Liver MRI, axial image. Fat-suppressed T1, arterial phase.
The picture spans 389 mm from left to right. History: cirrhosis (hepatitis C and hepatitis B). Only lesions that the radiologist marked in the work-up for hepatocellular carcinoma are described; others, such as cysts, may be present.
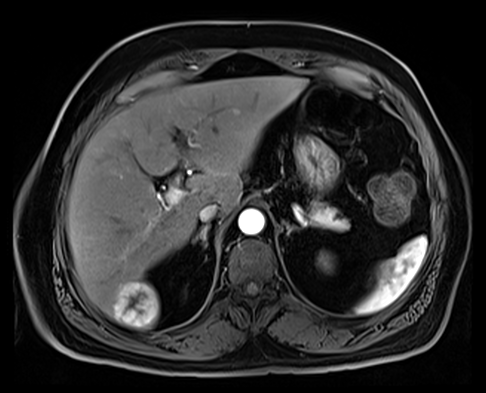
Description: Observation of 50 mm in segments 6 and 7. It is hyperenhancing in the arterial phase.
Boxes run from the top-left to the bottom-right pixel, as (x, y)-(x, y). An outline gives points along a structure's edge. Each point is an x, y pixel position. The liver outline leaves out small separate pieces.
Bounding box of the observation: (114, 283)-(157, 327).
Summary: Reading of the full exam: LI-RADS LR-5. HCC by imaging criteria.
The liver's border passes through (279, 78) (303, 80) (304, 85) (291, 100) (274, 112) (264, 123) (251, 157) (236, 174) (238, 187) (230, 204) (224, 209) (224, 205) (218, 199) (211, 199) (198, 207) (195, 213) (194, 226) (186, 239) (146, 265) (144, 279) (153, 291) (157, 303) (157, 317) (154, 324) (147, 328) (132, 328) (114, 315) (109, 314) (87, 289) (83, 275) (80, 272) (80, 262) (72, 242) (69, 225) (74, 176) (83, 154) (95, 136) (103, 128) (125, 114) (126, 111) (156, 96) (169, 95) (178, 90) (202, 87) (207, 84) (218, 84) (230, 80) (276, 80).